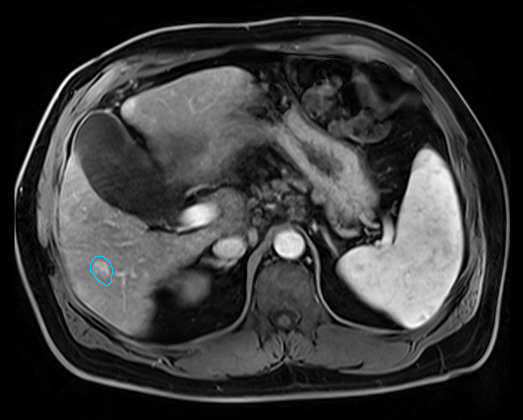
MRI abdomen, liver protocol, axial image.
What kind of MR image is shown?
T1 fat-sat after contrast, arterial phase.
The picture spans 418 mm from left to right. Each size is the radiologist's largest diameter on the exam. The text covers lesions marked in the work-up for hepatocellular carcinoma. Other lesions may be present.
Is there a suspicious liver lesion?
There is a 21 mm lesion in segment 6. It is hyperenhancing in the arterial phase.
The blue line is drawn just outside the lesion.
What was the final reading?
On the whole exam it was read as LR-3, intermediate probability of malignancy. Recorded as a presumed dysplastic nodule; not diagnosed as HCC.